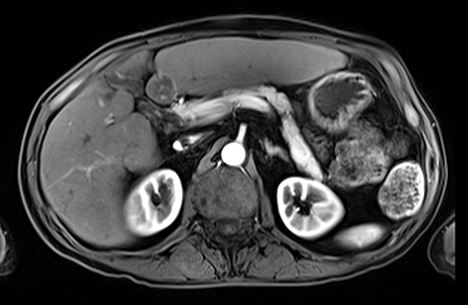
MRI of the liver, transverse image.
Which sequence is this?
Fat-suppressed T1, arterial phase.
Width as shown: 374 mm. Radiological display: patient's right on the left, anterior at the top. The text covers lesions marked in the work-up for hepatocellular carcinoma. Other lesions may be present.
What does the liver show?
There is a 2.6 cm segment III nodule. It is darker than the liver in the arterial phase. Arterial phase hyperenhancement was recorded for this lesion but is not obvious on this image.
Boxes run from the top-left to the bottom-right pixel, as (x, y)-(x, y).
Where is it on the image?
Position of the nodule: (146, 74)-(177, 103).
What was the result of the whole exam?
With all sequences, the radiologist's category is LI-RADS category LR-5 (definitely HCC). Biopsy showed poorly differentiated hepatocellular carcinoma.